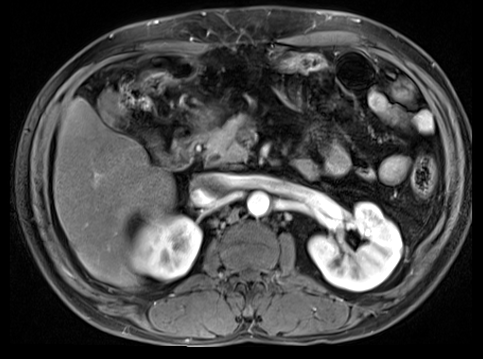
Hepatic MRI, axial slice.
Fat-suppressed T1, arterial phase.
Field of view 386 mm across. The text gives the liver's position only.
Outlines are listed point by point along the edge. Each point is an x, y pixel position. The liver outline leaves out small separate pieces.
The liver's border passes through 78,102 83,102 97,125 102,130 113,136 126,140 137,147 146,159 147,168 152,171 166,173 169,176 171,183 171,199 166,206 161,208 142,206 128,213 122,221 120,232 122,260 126,270 135,281 133,284 128,286 109,280 95,273 84,263 59,211 55,187 56,172 61,153 61,143 68,118 73,107.